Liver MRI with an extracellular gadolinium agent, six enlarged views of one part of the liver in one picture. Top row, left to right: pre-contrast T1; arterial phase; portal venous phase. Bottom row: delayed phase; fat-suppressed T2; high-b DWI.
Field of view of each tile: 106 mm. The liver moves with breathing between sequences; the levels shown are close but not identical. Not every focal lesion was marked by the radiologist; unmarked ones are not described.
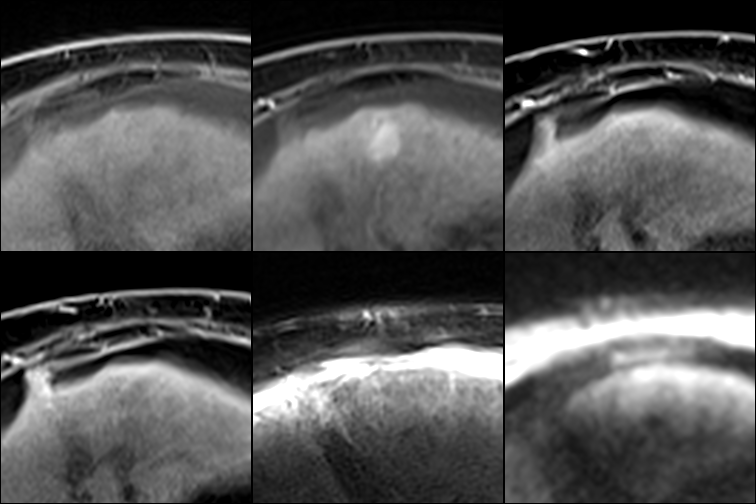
An 18 mm lesion in segment 3 is seen. It shows arterial phase hyperenhancement. It is about isointense to the liver in the portal venous phase and shows no capsule. It is partly darker than the liver in the delayed phase (subtle washout). It is brighter than the liver on high b-value diffusion. It is not visible on pre-contrast T1 or on T2.
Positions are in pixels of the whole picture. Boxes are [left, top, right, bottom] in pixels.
Position of the lesion on the arterial phase tile: [370, 123, 397, 159]. Major LI-RADS features recorded: arterial phase hyperenhancement and washout. LI-RADS category LR-5 (definitely HCC). Diagnosed as hepatocellular carcinoma on imaging.